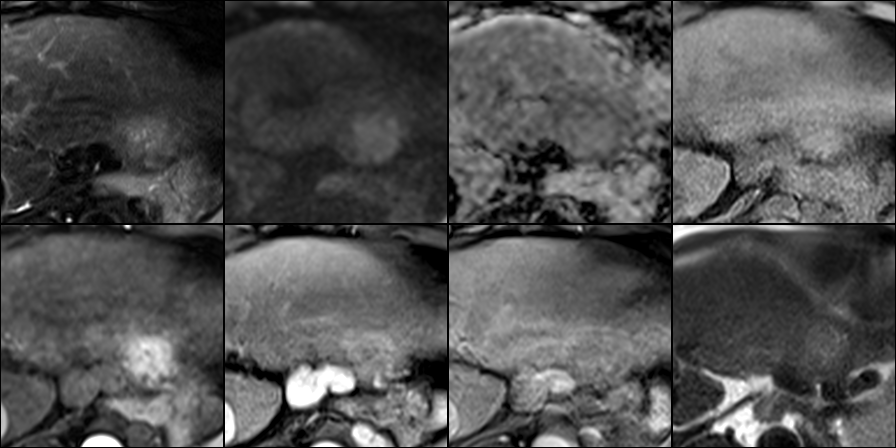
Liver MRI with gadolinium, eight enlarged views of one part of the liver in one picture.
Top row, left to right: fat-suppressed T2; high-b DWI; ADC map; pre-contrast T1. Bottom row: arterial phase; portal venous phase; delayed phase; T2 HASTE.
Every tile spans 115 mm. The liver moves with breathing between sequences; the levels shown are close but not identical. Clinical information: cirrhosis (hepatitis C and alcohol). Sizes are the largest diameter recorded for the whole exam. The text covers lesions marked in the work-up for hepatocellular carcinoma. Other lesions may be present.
FINDINGS: This image shows an observation of 37 mm in segment 2. It is brighter than the liver on T2. It has high signal on high b-value diffusion. It is visible on the ADC map. It is about isointense to the liver on pre-contrast T1. It shows arterial phase hyperenhancement. It is brighter than the liver in the portal venous phase and has no enhancing capsule. It is brighter than the liver in the delayed phase. The radiologist also recorded washout, which is hard to see on these views.
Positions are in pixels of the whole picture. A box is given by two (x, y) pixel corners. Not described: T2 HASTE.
On the pre-contrast T1 tile, the observation lies within (796, 104)-(850, 152).
Impression: 37 mm observation in segment 2. LR-5, definitely HCC. Diagnosed as hepatocellular carcinoma on imaging.